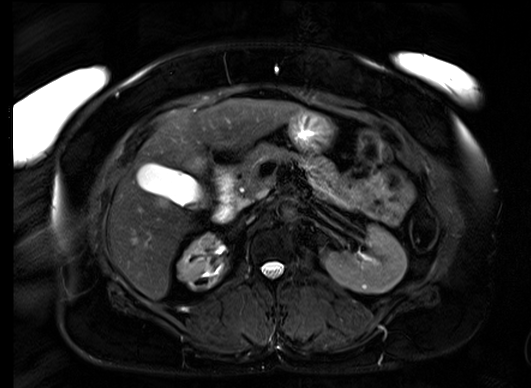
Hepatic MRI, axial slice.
T2 with fat suppression.
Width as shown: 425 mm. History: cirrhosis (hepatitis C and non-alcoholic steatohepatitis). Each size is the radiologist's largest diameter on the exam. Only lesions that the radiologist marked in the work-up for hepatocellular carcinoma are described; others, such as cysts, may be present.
Findings: An 18 mm segment 5 nodule is seen. It is mildly hyperintense on T2. This slice passes off its center.